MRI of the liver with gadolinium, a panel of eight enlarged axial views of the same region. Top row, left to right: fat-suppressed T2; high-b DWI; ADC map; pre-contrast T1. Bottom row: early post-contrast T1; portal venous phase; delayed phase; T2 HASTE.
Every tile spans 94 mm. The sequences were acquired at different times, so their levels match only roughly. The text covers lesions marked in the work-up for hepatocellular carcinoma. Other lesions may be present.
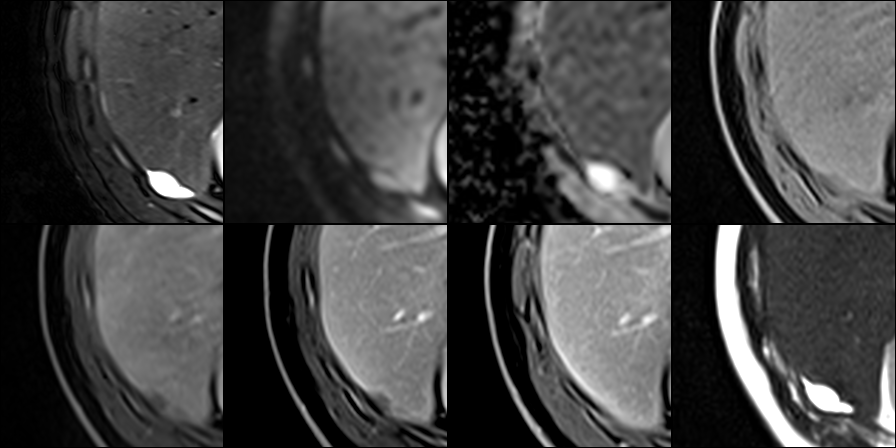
Conclusion: No hepatocellular carcinoma was diagnosed in this patient. Background: cirrhosis.